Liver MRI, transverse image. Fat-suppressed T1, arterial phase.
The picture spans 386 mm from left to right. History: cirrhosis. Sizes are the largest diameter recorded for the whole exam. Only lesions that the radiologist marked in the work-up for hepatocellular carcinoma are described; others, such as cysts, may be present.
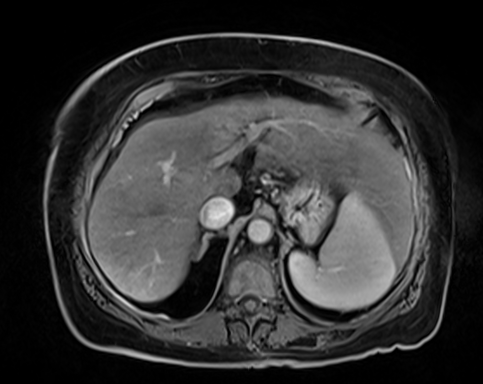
FINDINGS: Lesion of 4.4 cm in segment IV. It shows arterial phase hyperenhancement. It is cut away from its widest part here.
Impression: With all sequences, the radiologist's category is LR-5, definitely HCC. HCC by imaging criteria.